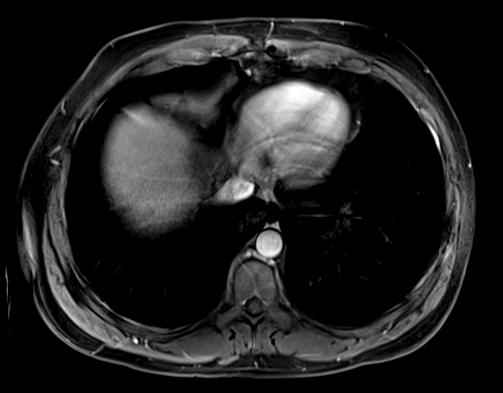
MRI of the liver, T1 fat-sat after contrast, portal venous phase, eight axial slices through the liver from superior to inferior.
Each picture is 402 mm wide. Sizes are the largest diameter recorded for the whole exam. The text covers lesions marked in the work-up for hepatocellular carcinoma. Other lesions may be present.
1.
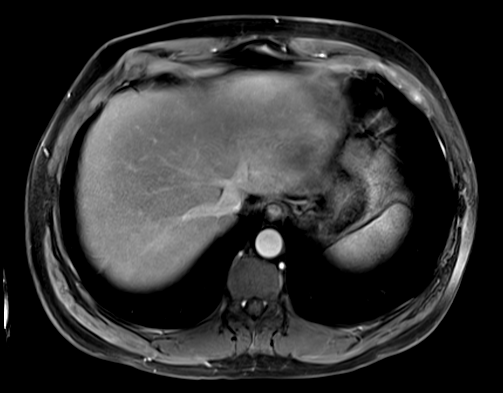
2.
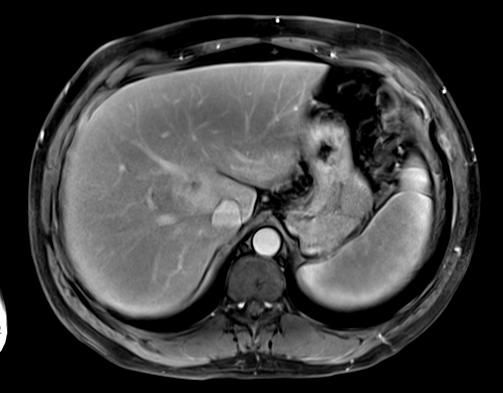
3. A 70 mm segment 1 lesion is brighter than the liver in the portal venous phase.
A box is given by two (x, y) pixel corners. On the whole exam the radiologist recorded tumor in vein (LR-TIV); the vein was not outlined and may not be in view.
Position of the lesion in segment 1: (172, 171)-(220, 212).
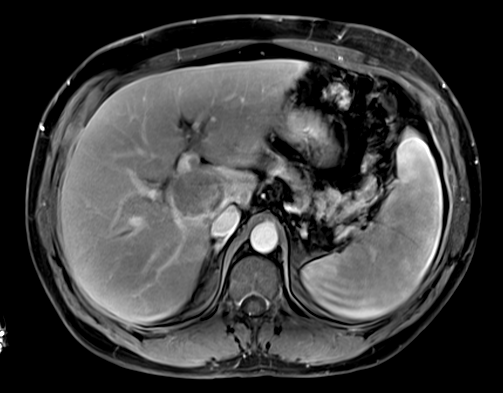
4. The lesion in segment 1 is seen again. The lesion in segment 1 lies within (174, 158)-(250, 221).
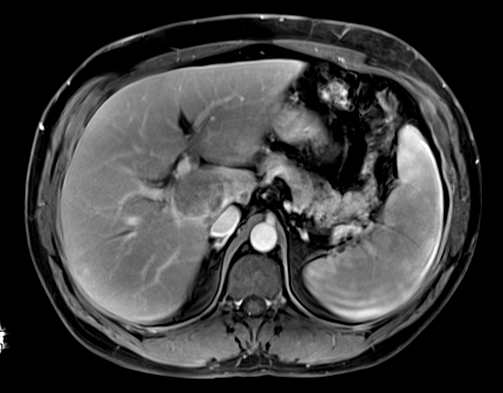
5. A lesion of 19 mm in segment 7 is about isointense to the liver in the portal venous phase and is bordered by an enhancing capsule. Position of the lesion in segment 7: (76, 266)-(85, 283). The lesion in segment 1 is seen again. Position of the lesion in segment 1: (173, 157)-(248, 220).
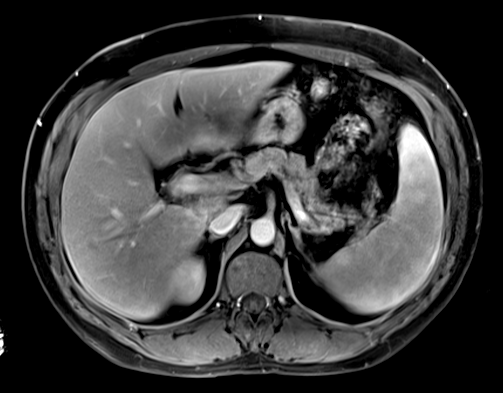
6.
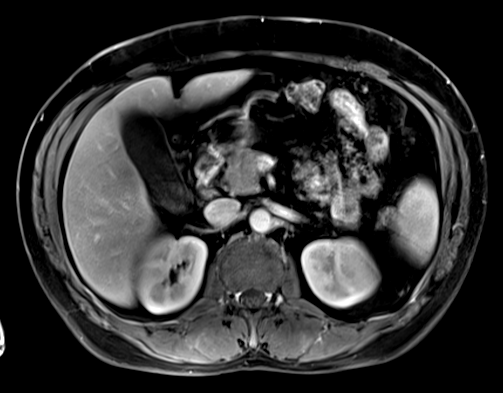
7.
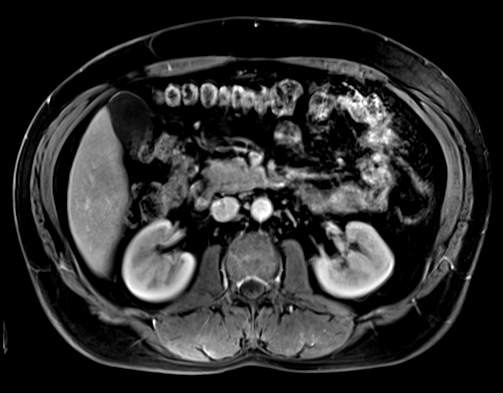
8.
- Findings: The 22 mm lesion in segment 8 cannot be told from the liver in the portal venous phase. The 24 mm lesion in segment 5 has no correlate in the portal venous phase.
- Impression: Four lesions marked on this exam: 19 mm segment 7 lesion, LR-5, biopsy-proven HCC; lesion of 24 mm in segment 5, LR-3, presumed dysplastic nodule; 22 mm lesion in segment 8, LR-3, biopsy-proven dysplastic nodule; lesion of 70 mm in segment 1, recorded as HCC. Multiple tumors, beyond early stage by the Barcelona criteria. The liver is cirrhotic. The radiologist recorded mild cirrhotic distortion.